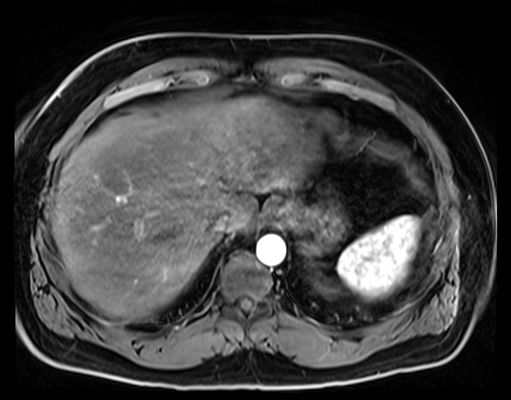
MRI abdomen, liver protocol, transverse image.
Arterial phase T1 with fat suppression.
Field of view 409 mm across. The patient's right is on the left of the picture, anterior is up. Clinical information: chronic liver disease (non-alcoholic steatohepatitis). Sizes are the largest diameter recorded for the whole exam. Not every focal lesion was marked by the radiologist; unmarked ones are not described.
Impression: This patient had no HCC.
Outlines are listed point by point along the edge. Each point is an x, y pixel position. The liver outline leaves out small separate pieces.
Liver outline: 226,100 250,101 254,104 278,112 287,118 295,127 299,137 295,156 280,176 262,186 251,187 241,191 252,200 255,204 255,209 240,229 235,231 231,230 230,222 232,214 228,210 223,210 205,226 206,231 212,233 217,238 186,280 172,294 154,307 143,311 117,310 109,308 96,301 77,282 61,235 61,207 64,190 69,170 75,160 101,133 126,119 135,116 158,116 181,112 194,106.